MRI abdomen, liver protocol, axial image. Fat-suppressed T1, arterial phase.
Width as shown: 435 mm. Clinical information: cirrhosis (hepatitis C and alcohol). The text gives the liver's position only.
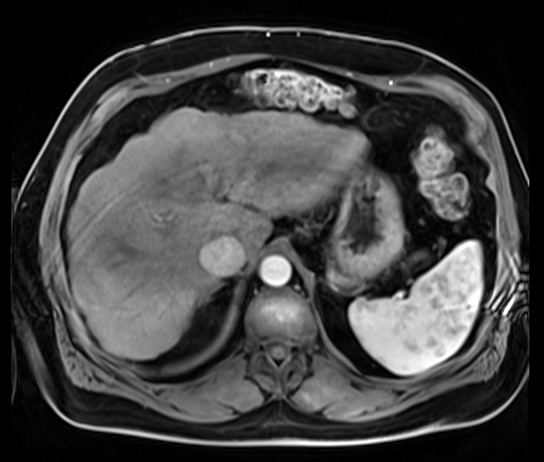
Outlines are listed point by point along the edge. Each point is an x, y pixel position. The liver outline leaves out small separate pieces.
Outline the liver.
The liver's border passes through 183,110 196,110 204,115 217,115 232,119 255,116 299,118 320,129 355,131 362,137 362,148 309,202 285,207 261,207 256,204 233,200 220,191 213,191 211,197 214,200 263,219 267,228 252,254 237,236 227,232 215,232 201,247 198,261 207,273 216,278 216,287 192,308 184,328 170,344 145,356 129,356 108,348 100,340 87,311 80,302 71,274 72,211 85,185 93,175 114,163 134,139 151,131 156,121.